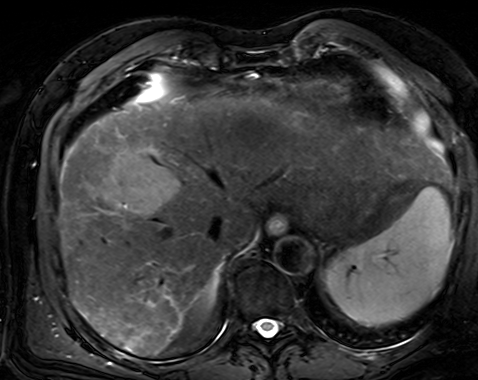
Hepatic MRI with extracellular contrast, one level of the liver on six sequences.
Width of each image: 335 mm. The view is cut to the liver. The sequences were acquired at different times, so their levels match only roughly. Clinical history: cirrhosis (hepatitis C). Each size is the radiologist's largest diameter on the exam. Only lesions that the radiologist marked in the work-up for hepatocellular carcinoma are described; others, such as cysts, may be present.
(1/6) T2 fat-sat. A 70 mm segment 8 lesion is mildly hyperintense on T2.
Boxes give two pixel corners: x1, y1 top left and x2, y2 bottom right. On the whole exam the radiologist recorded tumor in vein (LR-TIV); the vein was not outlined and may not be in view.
Position of the lesion: x1=103 y1=154 x2=178 y2=215.
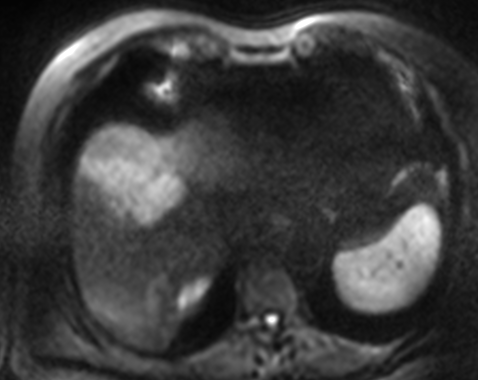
(2/6) DWI at high b-value, b800. The lesion is brighter than the liver on high b-value diffusion. Bounding box of the lesion: x1=81 y1=149 x2=185 y2=224.
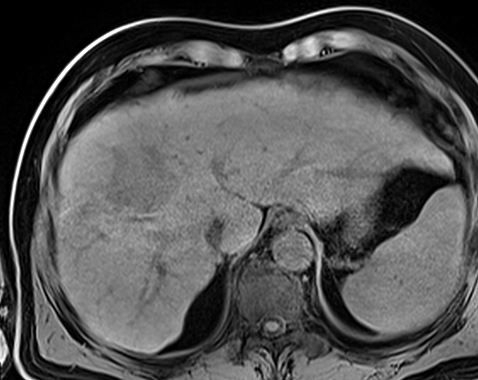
(3/6) Unenhanced T1 fat-sat. The lesion is darker than the liver on pre-contrast T1. Position of the lesion: x1=109 y1=143 x2=174 y2=209.
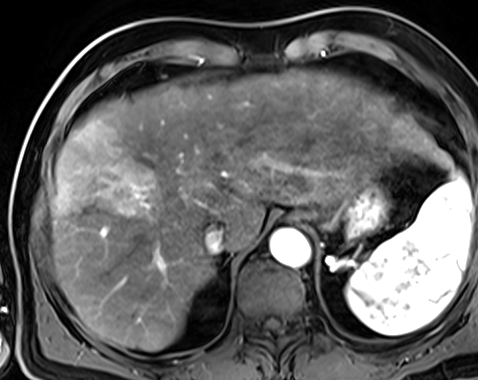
(4/6) Fat-suppressed T1, arterial phase. The lesion shows arterial phase hyperenhancement. Position of the lesion: x1=96 y1=148 x2=161 y2=219.
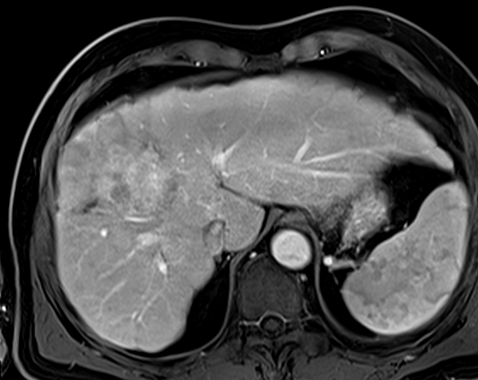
(5/6) Fat-suppressed T1, portal venous phase. The lesion is about isointense to the liver in the portal venous phase. Position of the lesion: x1=101 y1=149 x2=171 y2=216.
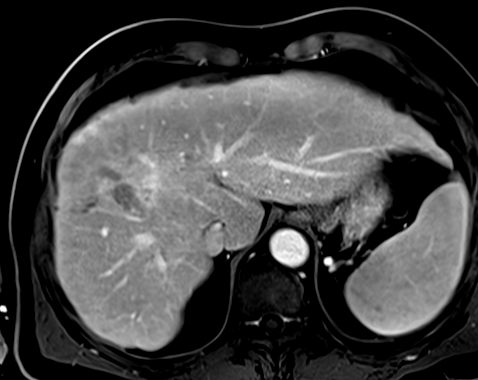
(6/6) Fat-suppressed T1, delayed phase. The lesion washes out in the delayed phase and has an enhancing capsule. Bounding box of the lesion: x1=97 y1=155 x2=157 y2=219.
- Impression: Lesion of 70 mm in segment 8. Further features on the exam: mosaic architecture, blood products in the lesion and necrosis. Recorded diagnosis: HCC.